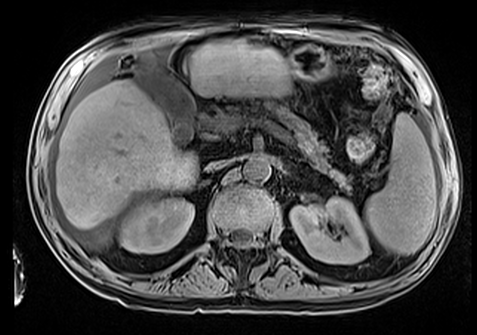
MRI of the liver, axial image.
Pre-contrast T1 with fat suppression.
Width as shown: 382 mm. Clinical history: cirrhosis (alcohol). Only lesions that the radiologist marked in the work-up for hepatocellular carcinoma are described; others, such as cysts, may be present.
Conclusion: This patient had no HCC.